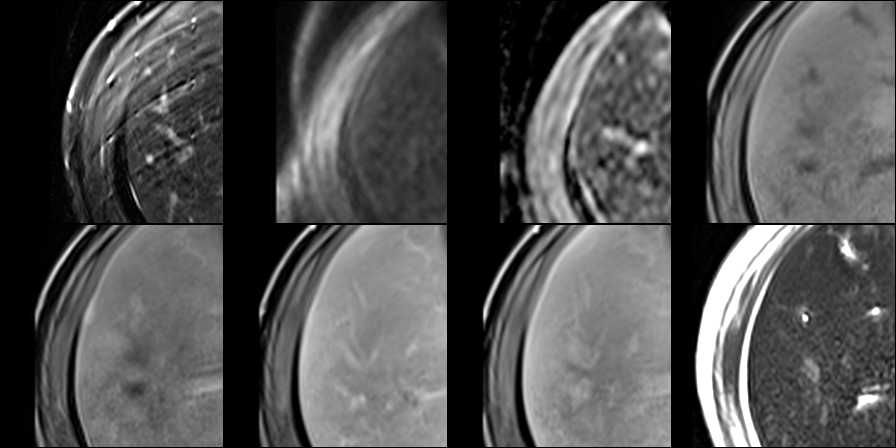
MRI abdomen, liver protocol with gadolinium, eight enlarged views of one part of the liver in one picture.
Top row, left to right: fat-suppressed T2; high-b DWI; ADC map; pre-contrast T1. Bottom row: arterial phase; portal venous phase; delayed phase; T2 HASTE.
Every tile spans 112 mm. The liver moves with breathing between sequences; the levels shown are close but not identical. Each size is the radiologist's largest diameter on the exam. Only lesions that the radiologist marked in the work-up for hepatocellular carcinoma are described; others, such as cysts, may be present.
No hepatocellular carcinoma was diagnosed in this patient. No cirrhosis was recorded.